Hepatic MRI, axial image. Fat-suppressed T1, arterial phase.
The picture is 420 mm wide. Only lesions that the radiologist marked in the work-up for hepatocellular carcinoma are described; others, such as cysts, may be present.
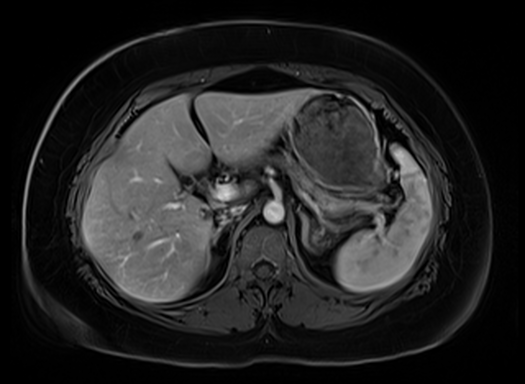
Description: This image shows a 1.4 cm nodule in segment 5. It is darker than the liver in the arterial phase.
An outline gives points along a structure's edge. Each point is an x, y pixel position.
The outline of the nodule runs through (202, 205) (205, 205) (211, 211) (211, 216) (207, 221) (201, 219) (197, 214) (199, 208).
Conclusion: Reading of the full exam: LR-2, probably benign. Recorded as a hemangioma.